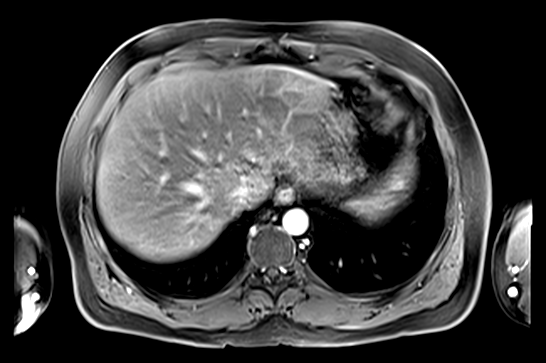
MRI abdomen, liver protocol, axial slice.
Delayed phase T1 with fat suppression.
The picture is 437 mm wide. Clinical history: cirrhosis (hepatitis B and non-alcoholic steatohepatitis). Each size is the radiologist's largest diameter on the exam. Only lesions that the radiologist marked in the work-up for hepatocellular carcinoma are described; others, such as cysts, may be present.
- Impression: This patient had no HCC.